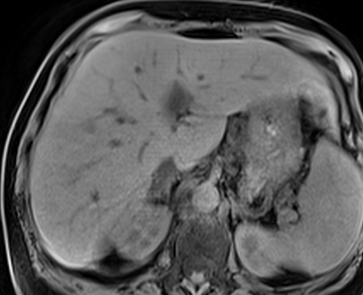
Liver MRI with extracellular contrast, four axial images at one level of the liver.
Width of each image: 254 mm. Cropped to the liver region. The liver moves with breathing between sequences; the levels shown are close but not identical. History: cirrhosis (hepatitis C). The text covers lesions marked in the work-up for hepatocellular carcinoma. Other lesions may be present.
(1/4) Fat-suppressed T1 before contrast. A 12 mm lesion in segment 8 is hypointense on pre-contrast T1.
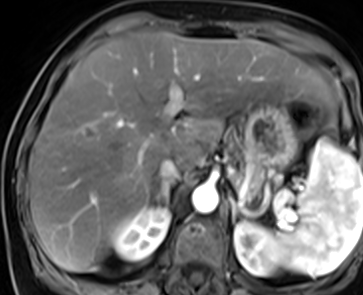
(2/4) T1 fat-sat after contrast, arterial phase. The lesion shows peripheral arterial enhancement.
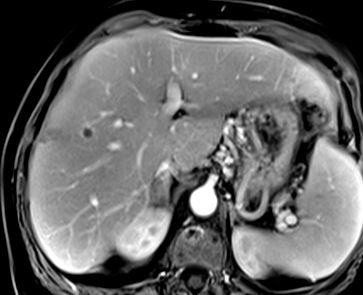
(3/4) Portal venous phase T1 with fat suppression. The lesion is darker than the liver in the portal venous phase.
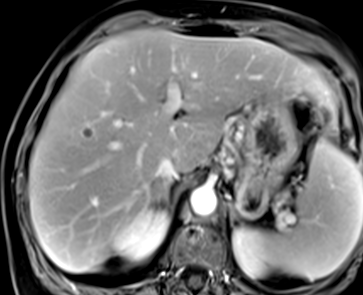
(4/4) Delayed phase T1 with fat suppression. The lesion is darker than the liver in the delayed phase.
The radiologist also recorded an enhancing capsule. Major LI-RADS features recorded: an enhancing capsule. Further features on the exam: fat in the lesion. LI-RADS LR-4. The major features alone give LR-3; ancillary features allow a step up to LR-4. Tissue diagnosis: moderately differentiated HCC.